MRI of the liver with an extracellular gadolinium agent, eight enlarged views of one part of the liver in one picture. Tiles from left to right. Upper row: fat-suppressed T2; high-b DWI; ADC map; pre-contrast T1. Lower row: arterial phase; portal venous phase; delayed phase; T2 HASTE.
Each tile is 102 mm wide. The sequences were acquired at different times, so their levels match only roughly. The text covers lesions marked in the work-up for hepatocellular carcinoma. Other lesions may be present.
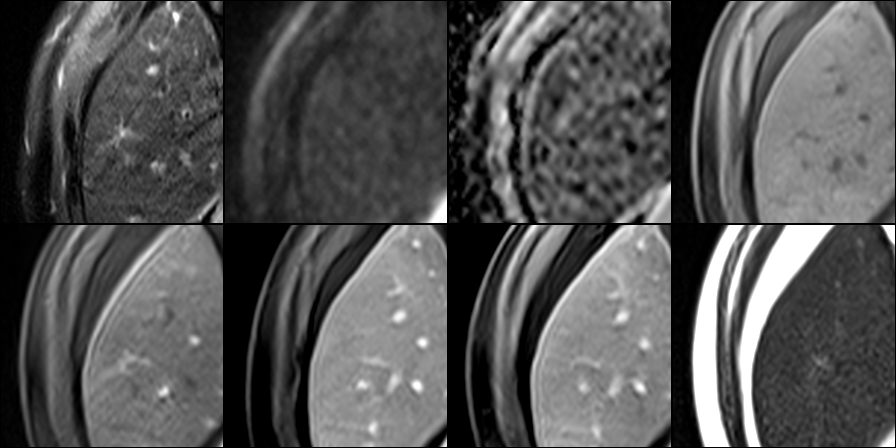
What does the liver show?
This patient had no HCC. Background: cirrhosis.